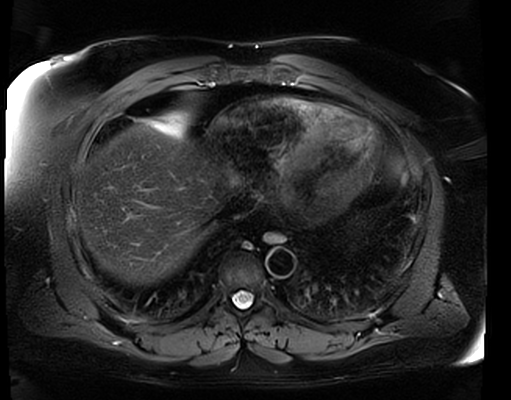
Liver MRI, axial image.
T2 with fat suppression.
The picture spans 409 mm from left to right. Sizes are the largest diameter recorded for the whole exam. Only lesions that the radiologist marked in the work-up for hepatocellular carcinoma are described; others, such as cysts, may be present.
- Impression: No HCC was found on this exam. Chronic liver disease without cirrhosis.
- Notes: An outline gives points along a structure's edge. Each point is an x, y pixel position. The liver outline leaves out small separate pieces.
Liver outline: 142,126 148,127 173,143 191,151 219,168 233,186 227,198 211,217 214,221 214,225 188,252 188,254 157,276 133,281 113,275 101,265 95,256 86,237 86,224 84,221 84,210 82,207 82,187 90,165 98,156 118,137 139,129.